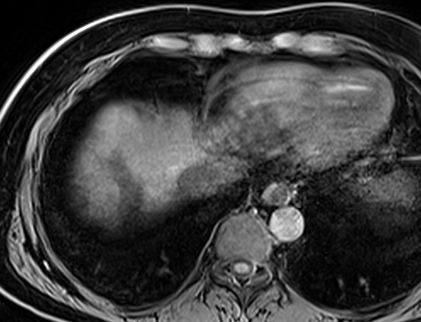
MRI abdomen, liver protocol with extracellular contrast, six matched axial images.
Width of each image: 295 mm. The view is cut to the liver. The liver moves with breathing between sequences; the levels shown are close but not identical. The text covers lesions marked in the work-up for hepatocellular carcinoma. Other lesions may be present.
(1/6) Unenhanced T1 fat-sat. The 12 mm segment 4 observation cannot be told from the liver on pre-contrast T1.
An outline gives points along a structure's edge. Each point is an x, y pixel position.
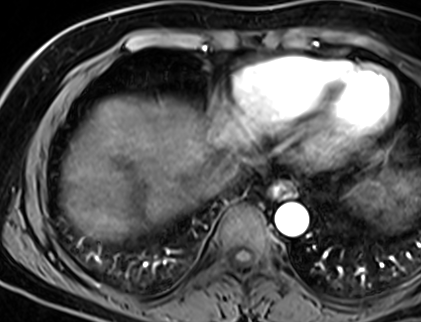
(2/6) Arterial phase, first of three in one breath-hold.
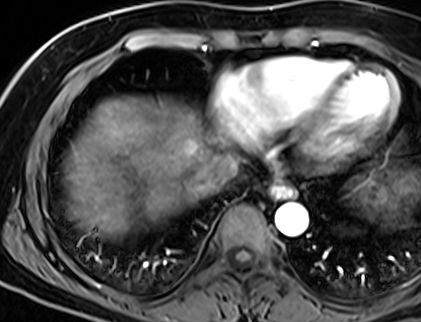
(3/6) Second of three arterial acquisitions.
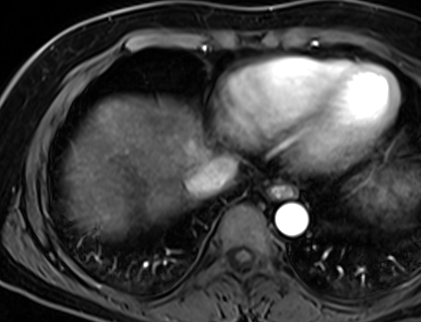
(4/6) Arterial phase, third of three in one breath-hold. The observation enhances more than the liver in the arterial phase. Outline of the observation: 189,140 192,140 195,144 195,150 191,155 187,154 183,149 184,144.
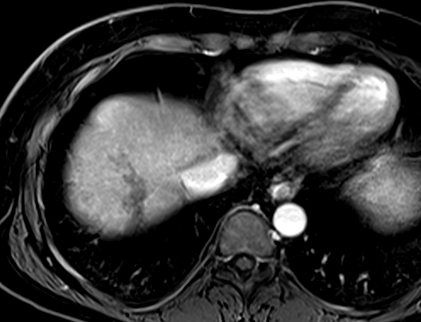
(5/6) Fat-suppressed T1, portal venous phase. The observation is not visible in the portal venous phase.
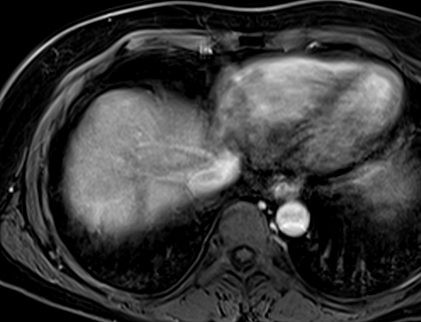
(6/6) Fat-suppressed T1, delayed phase. The observation cannot be told from the liver in the delayed phase.
{"impression": "12 mm segment 4 observation. Major LI-RADS features recorded: arterial phase hyperenhancement. LI-RADS category LR-4 (probably HCC). The major features alone give LR-3; ancillary features allow a step up to LR-4. Recorded as a presumed dysplastic nodule; not diagnosed as HCC."}